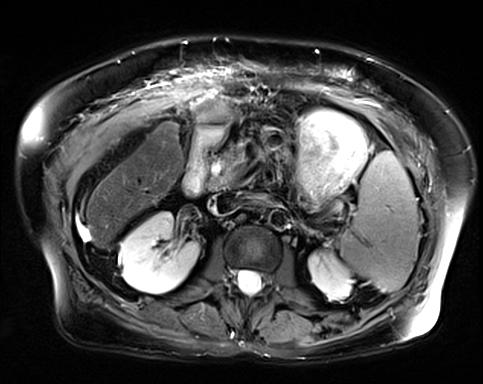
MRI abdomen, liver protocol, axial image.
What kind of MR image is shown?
Fat-suppressed T2.
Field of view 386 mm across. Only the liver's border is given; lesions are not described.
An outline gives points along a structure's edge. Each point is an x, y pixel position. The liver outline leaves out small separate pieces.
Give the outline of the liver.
Liver outline: (165, 123) (173, 123) (177, 126) (177, 145) (183, 159) (183, 165) (178, 175) (169, 185) (161, 198) (132, 215) (123, 224) (108, 246) (100, 247) (95, 240) (94, 233) (89, 222) (89, 205) (91, 200) (105, 180) (140, 152) (147, 141). A separate part of the liver in this plane: (214, 100) (217, 100) (227, 106) (230, 109) (231, 116) (225, 120) (199, 120) (197, 118) (196, 111).